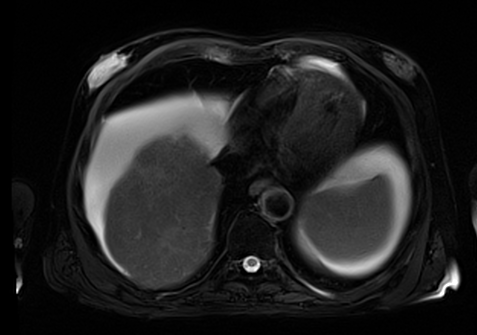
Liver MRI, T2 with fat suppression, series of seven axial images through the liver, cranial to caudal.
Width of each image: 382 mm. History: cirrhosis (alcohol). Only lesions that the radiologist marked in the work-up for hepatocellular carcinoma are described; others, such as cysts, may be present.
Image 1
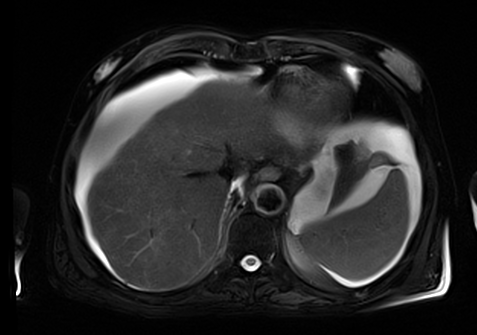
Image 2
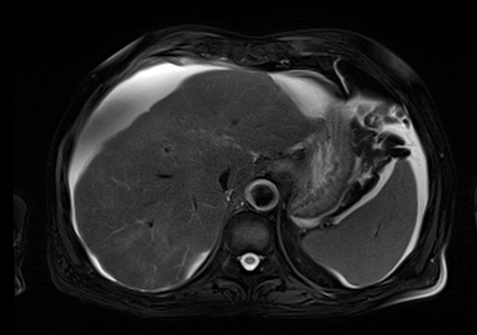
Image 3
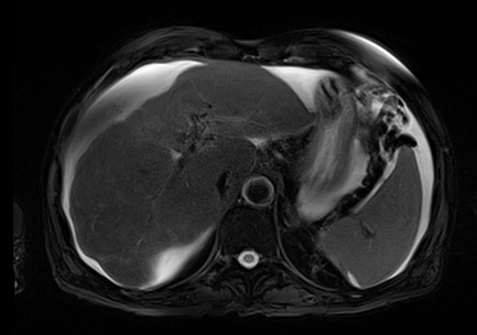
Image 4
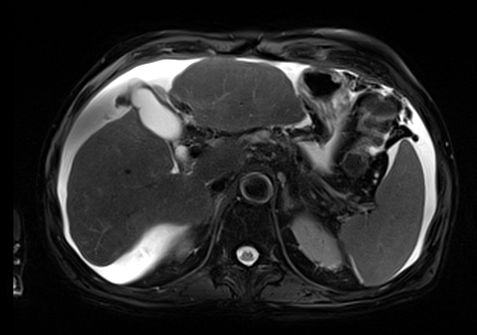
Image 5
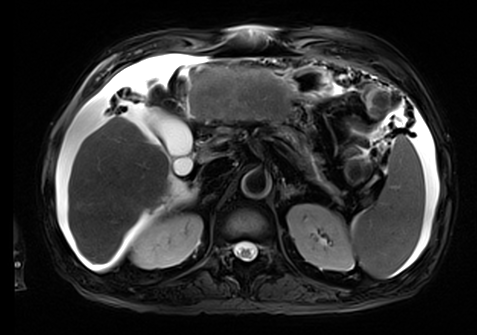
Image 6
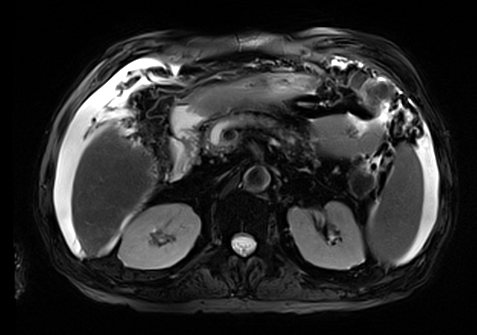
Image 7
{"impression": "No hepatocellular carcinoma was diagnosed in this patient."}